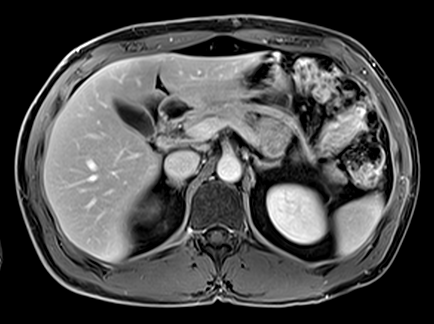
MRI abdomen, liver protocol, axial slice.
Fat-suppressed T1, delayed phase.
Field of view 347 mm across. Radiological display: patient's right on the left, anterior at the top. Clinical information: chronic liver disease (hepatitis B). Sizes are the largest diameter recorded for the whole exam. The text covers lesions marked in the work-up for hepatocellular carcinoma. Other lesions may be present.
No HCC was found on this exam.